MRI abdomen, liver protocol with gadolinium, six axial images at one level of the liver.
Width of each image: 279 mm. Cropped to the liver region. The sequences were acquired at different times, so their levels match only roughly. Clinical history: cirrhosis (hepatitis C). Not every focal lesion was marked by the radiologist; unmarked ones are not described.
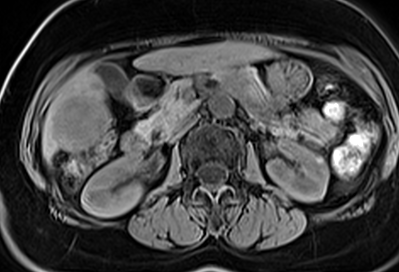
(1/6) Pre-contrast T1 with fat suppression. A 47 mm observation in segment 5 is darker than the liver on pre-contrast T1.
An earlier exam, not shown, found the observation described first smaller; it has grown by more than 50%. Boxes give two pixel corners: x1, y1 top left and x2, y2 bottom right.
Bounding box of the observation: x1=52 y1=96 x2=109 y2=148.
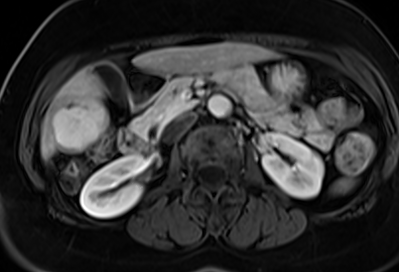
(2/6) Fat-suppressed T1, arterial phase. The observation enhances more than the liver in the arterial phase. Position of the observation: x1=52 y1=97 x2=108 y2=151.
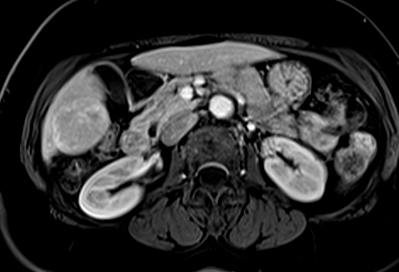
(3/6) Portal venous phase T1 with fat suppression. The observation has nearly the same signal as the liver in the portal venous phase and is bordered by an enhancing capsule. Position of the observation: x1=54 y1=100 x2=107 y2=153.
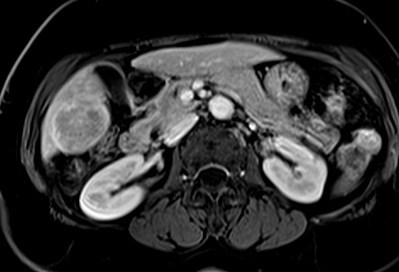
(4/6) Fat-suppressed T1, delayed phase. The observation is darker than the liver in the delayed phase (washout) and has an enhancing capsule. The observation lies within x1=54 y1=96 x2=109 y2=153.
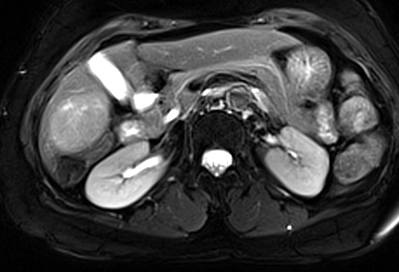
(5/6) T2 with fat suppression. The observation is mildly hyperintense on T2. The observation lies within x1=51 y1=94 x2=107 y2=152.
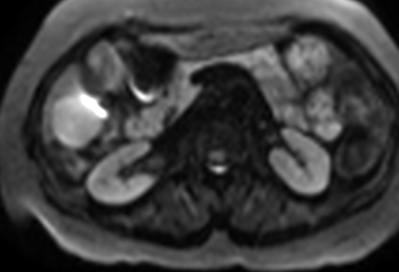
(6/6) DWI at high b-value, b800. The observation is markedly hyperintense on high b-value diffusion. Bounding box of the observation: x1=54 y1=95 x2=106 y2=147.
Summary: 47 mm observation in segment 5. Major features: arterial phase hyperenhancement, washout, an enhancing capsule and threshold growth. Further features on the exam: mosaic architecture. LI-RADS category LR-5 (definitely HCC). Biopsy showed well differentiated hepatocellular carcinoma.